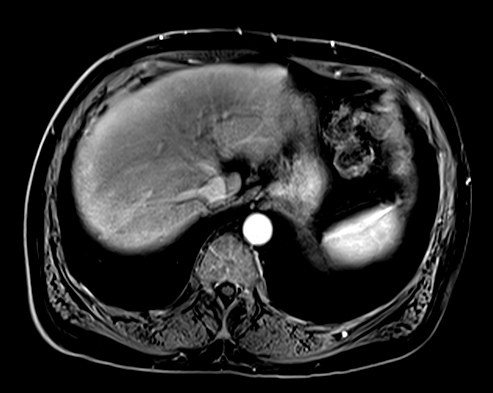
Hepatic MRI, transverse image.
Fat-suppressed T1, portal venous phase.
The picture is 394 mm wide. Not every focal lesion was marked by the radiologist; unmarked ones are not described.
Reading: This image shows a nodule of 9 mm in segment IV. It has nearly the same signal as the liver in the portal venous phase and shows no capsule. The radiologist also recorded washout in the portal venous phase, which is at most subtle on this image.
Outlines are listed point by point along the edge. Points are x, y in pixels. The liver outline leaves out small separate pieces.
IMPRESSION: On the whole exam it was read as LI-RADS category LR-4 (probably HCC). The radiologist's working diagnosis was a dysplastic nodule.
Liver outline: 213,66 254,66 256,68 272,69 274,71 285,71 285,77 289,87 297,94 310,96 313,105 313,130 315,133 315,143 311,148 300,149 290,137 287,137 269,156 257,165 254,165 247,157 221,159 221,171 226,174 235,174 238,180 238,189 229,193 224,179 219,174 205,181 196,190 204,199 204,210 166,242 154,248 127,249 121,246 114,246 98,237 83,221 77,202 77,196 75,194 75,169 77,162 94,129 102,119 123,105 137,91 143,88 144,85 176,72 196,71 202,68 211,68.